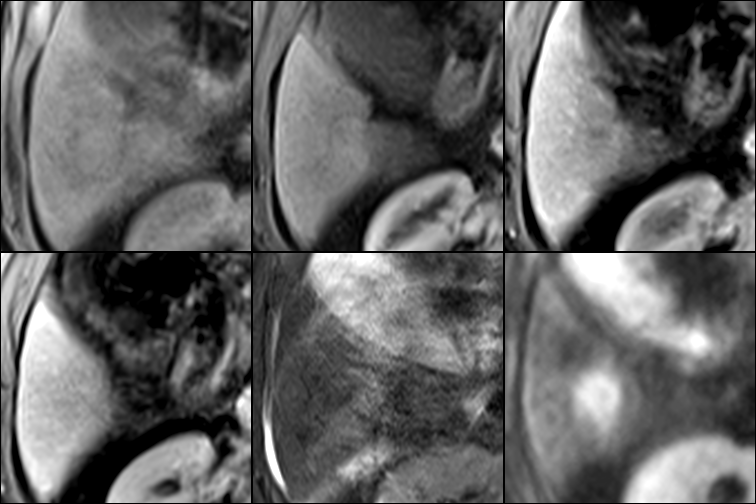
MRI abdomen, liver protocol with an extracellular gadolinium agent, six enlarged views of one part of the liver in one picture.
Tiles from left to right. Upper row: pre-contrast T1; arterial phase; portal venous phase. Lower row: delayed phase; fat-suppressed T2; high-b DWI.
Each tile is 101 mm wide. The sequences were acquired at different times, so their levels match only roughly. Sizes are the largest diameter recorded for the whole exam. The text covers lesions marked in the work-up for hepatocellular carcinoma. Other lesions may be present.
Findings: A 30 mm segment 5 lesion is seen. It is about isointense to the liver on pre-contrast T1. It is about isointense to the liver in the arterial phase. It washes out in the delayed phase and shows no capsule. It is hyperintense on high b-value diffusion. Arterial phase hyperenhancement was recorded for this lesion but is not obvious on these views.
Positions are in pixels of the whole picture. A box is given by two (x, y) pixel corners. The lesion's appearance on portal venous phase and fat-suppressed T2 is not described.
On the arterial phase tile, the lesion lies within (329, 116)-(369, 183). Position of the lesion on the delayed phase tile: (75, 378)-(110, 425).
Impression: 30 mm lesion in segment 5. LR-5, definitely HCC. HCC by imaging criteria.